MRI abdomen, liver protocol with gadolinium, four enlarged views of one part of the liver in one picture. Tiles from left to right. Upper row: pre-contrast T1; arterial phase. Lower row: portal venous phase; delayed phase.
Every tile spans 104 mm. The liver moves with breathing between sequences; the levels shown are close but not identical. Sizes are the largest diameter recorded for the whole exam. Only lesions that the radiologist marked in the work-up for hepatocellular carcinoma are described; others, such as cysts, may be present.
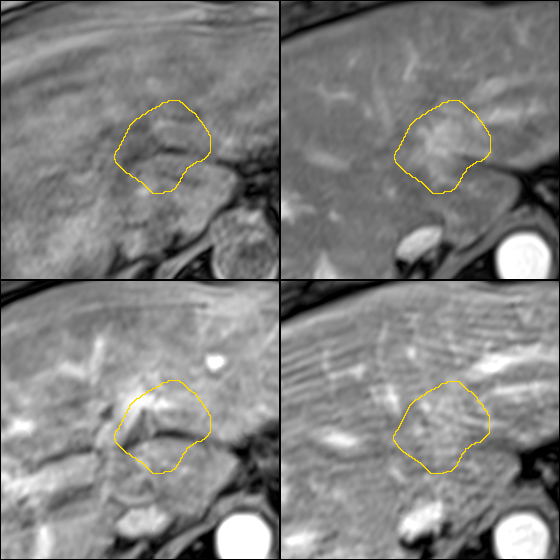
Description: There is a lesion in segments 2 and 4. It has nearly the same signal as the liver on pre-contrast T1. It shows arterial phase hyperenhancement. It shows washout in the portal venous phase and has an enhancing capsule. It has nearly the same signal as the liver in the delayed phase.
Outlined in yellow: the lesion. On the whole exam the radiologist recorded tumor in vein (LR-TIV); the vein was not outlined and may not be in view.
Impression: Lesion in segments 2 and 4. Biopsy showed well differentiated hepatocellular carcinoma.